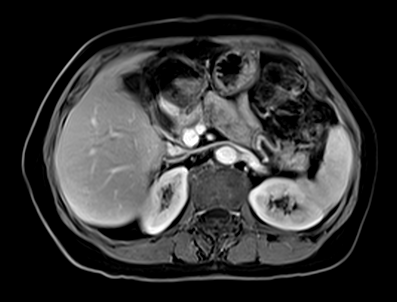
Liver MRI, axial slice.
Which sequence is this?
Portal venous phase T1 with fat suppression.
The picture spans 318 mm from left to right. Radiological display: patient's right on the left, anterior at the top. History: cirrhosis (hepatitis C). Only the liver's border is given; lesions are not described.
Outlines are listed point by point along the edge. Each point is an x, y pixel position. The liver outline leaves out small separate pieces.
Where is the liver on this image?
The outline of the liver runs through 150,53 154,54 141,61 138,70 122,74 119,77 119,83 120,87 137,103 147,125 156,135 160,143 159,157 143,194 135,206 131,218 122,224 117,224 115,226 103,226 86,217 72,203 66,191 59,168 60,148 66,129 75,111 90,91 98,75 115,61 123,57 147,55.